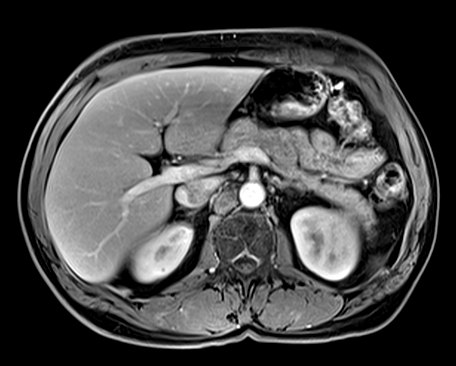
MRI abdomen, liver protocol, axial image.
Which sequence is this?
T1 fat-sat after contrast, portal venous phase.
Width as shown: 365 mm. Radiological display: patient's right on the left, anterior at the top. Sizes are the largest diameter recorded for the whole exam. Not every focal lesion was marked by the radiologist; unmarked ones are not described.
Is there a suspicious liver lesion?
No hepatocellular carcinoma was diagnosed in this patient. No cirrhosis was recorded.
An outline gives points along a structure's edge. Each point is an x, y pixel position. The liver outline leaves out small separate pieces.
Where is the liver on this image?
The outline of the liver runs through (210, 68) (260, 69) (261, 71) (226, 115) (221, 131) (209, 150) (204, 152) (176, 152) (170, 150) (166, 146) (166, 132) (171, 122) (169, 120) (153, 124) (159, 135) (157, 150) (150, 153) (132, 153) (135, 157) (147, 162) (150, 172) (145, 177) (123, 187) (117, 196) (116, 204) (119, 211) (125, 216) (129, 207) (140, 196) (156, 188) (172, 187) (169, 194) (171, 212) (160, 224) (148, 232) (142, 233) (126, 248) (112, 275) (102, 279) (87, 279) (81, 276) (69, 264) (51, 236) (45, 197) (48, 180) (57, 156) (83, 111) (97, 95) (125, 78) (149, 71).